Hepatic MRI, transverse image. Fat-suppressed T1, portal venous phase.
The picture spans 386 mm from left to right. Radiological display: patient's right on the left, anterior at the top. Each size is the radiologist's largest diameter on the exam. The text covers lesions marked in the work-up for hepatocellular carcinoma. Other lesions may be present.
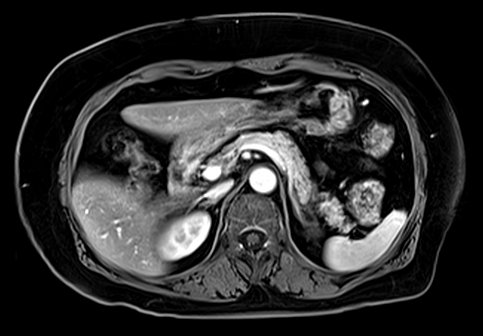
IMPRESSION: No hepatocellular carcinoma was diagnosed in this patient. No cirrhosis was recorded.
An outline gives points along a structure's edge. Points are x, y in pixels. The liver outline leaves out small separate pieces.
Liver outline: 85,179 107,179 127,197 142,207 160,206 159,212 150,231 150,246 154,255 160,262 160,270 158,272 147,272 145,270 135,269 117,261 105,254 92,238 83,223 80,212 75,203 75,187. A separate part of the liver in this plane: 213,100 237,100 239,101 239,104 216,113 199,117 169,132 161,132 156,129 138,126 126,117 126,111 132,106 178,105 180,103 211,102.